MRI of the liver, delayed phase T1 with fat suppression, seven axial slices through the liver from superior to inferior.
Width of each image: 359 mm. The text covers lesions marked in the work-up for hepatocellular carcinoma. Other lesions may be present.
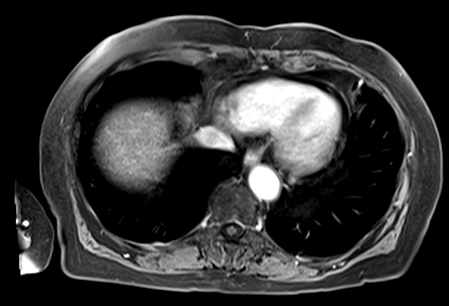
Image 1
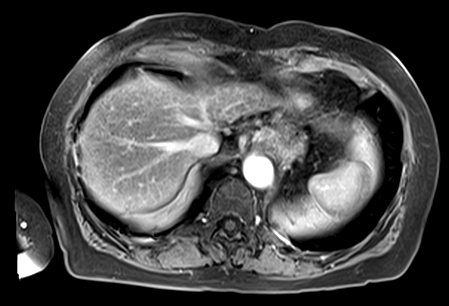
Image 2
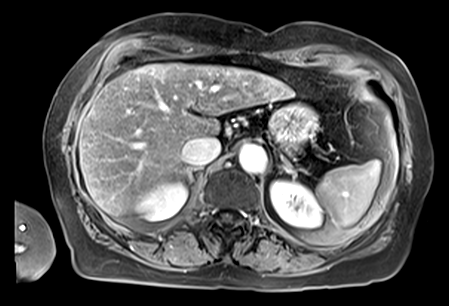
Image 3
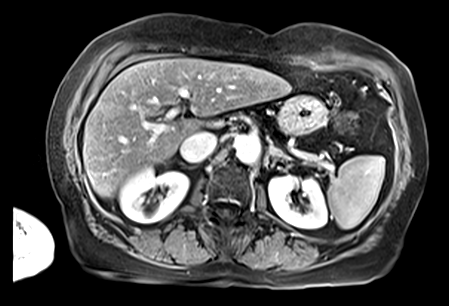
Image 4
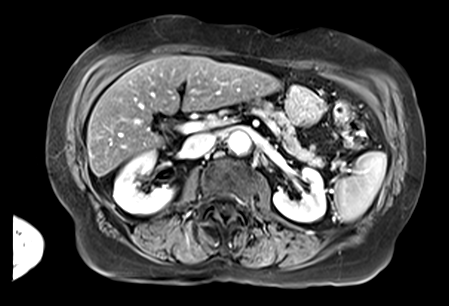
Image 5
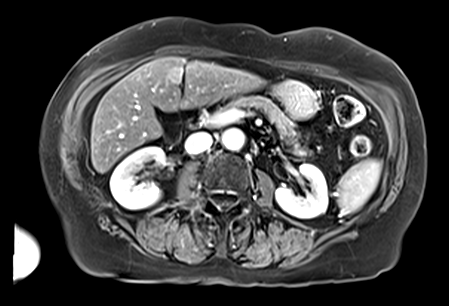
Image 6: A 14 mm segment IV lesion is brighter than the liver in the delayed phase and is bordered by an enhancing capsule.
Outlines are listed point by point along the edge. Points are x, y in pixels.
Outline of the lesion: 175,66 179,66 183,70 179,83 175,83 169,78 169,71.
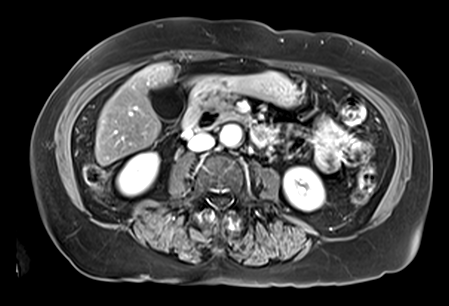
Image 7
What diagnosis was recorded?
One lesion marked on this exam: lesion of 14 mm in segment IV, LR-5, biopsy-proven HCC. Single tumor, very early stage by the Barcelona criteria. Chronic liver disease without cirrhosis. The radiologist recorded no cirrhotic distortion.